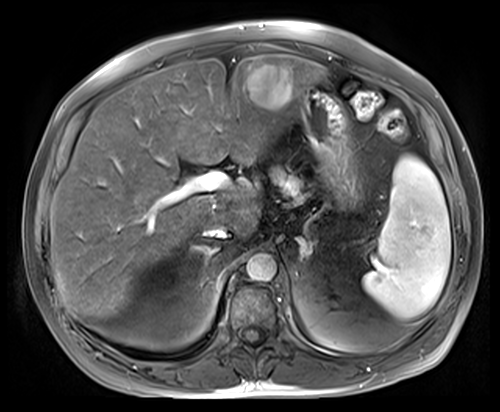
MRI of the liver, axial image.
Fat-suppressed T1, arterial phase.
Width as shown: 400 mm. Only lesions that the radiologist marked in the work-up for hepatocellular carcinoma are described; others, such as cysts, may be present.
Description: 42 mm observation in segment 3. It enhances more than the liver in the arterial phase.
Conclusion: With all sequences, the radiologist's category is LI-RADS category LR-5 (definitely HCC). HCC by imaging criteria.